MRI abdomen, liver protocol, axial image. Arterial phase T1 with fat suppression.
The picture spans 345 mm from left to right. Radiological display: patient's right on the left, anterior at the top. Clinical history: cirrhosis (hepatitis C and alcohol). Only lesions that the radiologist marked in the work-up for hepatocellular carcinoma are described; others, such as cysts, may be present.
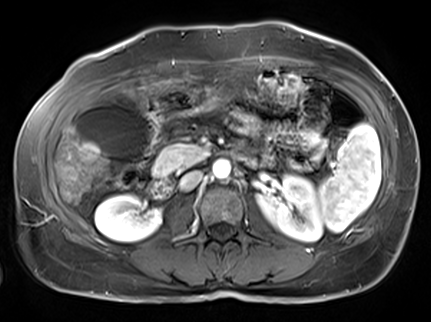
{"findings": "There is a 21 mm segment VI lesion. It is visible in the arterial phase. This image shows a lesion of 18 mm in segment VI. It is hyperintense in the arterial phase.",
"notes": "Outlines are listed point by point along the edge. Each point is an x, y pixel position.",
"position": "Outline of the 21 mm lesion in segment VI: 69,166 72,166 78,174 78,177 73,184 68,184 61,177 61,172 63,169. Outline of the 18 mm lesion in segment VI: 87,143 93,143 99,150 98,156 90,164 84,162 80,158 80,149.", "impression": "Whole exam. The 21 mm lesion in segment VI: LR-5, HCC by imaging. The 18 mm lesion in segment VI: LR-5, HCC by imaging."}